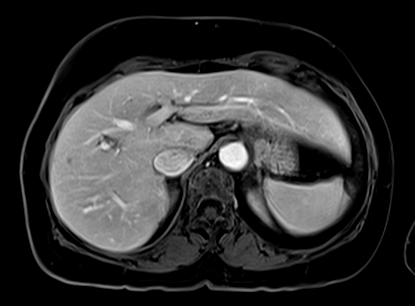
Hepatic MRI, axial slice.
Fat-suppressed T1, portal venous phase.
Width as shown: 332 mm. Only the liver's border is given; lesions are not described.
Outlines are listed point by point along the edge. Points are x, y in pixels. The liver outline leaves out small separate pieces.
The liver's border passes through (206, 69) (253, 71) (257, 74) (273, 77) (286, 84) (298, 87) (315, 96) (334, 118) (345, 137) (346, 160) (333, 155) (330, 156) (324, 152) (319, 153) (281, 128) (265, 128) (261, 126) (244, 125) (215, 125) (214, 126) (218, 129) (217, 141) (206, 153) (196, 160) (191, 169) (177, 179) (175, 184) (174, 212) (169, 221) (156, 230) (155, 236) (147, 248) (139, 251) (98, 248) (71, 231) (52, 208) (49, 200) (49, 151) (52, 143) (65, 129) (69, 122) (69, 118) (74, 111) (97, 89) (122, 75) (139, 74) (141, 72) (193, 72) (204, 71).